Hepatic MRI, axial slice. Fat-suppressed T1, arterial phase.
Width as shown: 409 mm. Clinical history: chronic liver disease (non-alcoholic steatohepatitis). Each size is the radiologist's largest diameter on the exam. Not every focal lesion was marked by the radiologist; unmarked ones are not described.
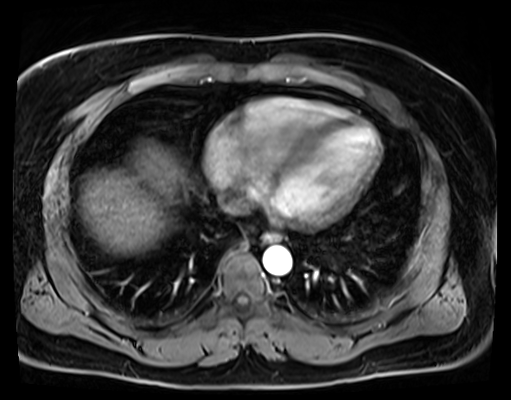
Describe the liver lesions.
This patient had no HCC.
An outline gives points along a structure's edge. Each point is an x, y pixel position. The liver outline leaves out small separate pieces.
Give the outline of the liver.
Liver outline: 142,145 149,145 156,148 164,153 175,164 184,169 190,182 191,190 176,201 171,207 167,215 165,232 157,245 144,256 135,259 125,259 114,256 104,250 94,238 87,225 86,196 90,184 99,174 121,164 136,146.